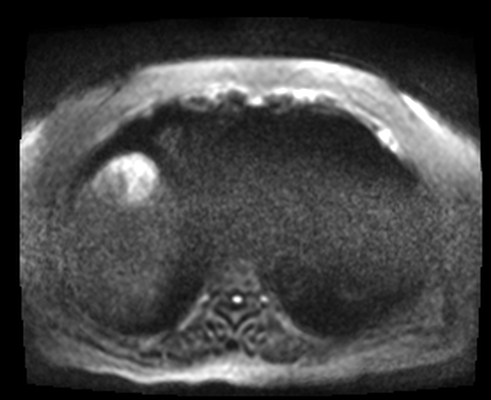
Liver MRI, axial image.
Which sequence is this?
DWI at high b-value, b800.
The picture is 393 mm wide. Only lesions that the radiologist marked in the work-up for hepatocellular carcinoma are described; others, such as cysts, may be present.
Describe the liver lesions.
This image shows a 57 mm observation in segment 8. It has high signal on high b-value diffusion.
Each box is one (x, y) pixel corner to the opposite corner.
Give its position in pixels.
Bounding box of the observation: (91, 152) to (157, 207).
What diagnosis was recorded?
With all sequences, the radiologist's category is LR-5 (definitely HCC). HCC by imaging criteria.